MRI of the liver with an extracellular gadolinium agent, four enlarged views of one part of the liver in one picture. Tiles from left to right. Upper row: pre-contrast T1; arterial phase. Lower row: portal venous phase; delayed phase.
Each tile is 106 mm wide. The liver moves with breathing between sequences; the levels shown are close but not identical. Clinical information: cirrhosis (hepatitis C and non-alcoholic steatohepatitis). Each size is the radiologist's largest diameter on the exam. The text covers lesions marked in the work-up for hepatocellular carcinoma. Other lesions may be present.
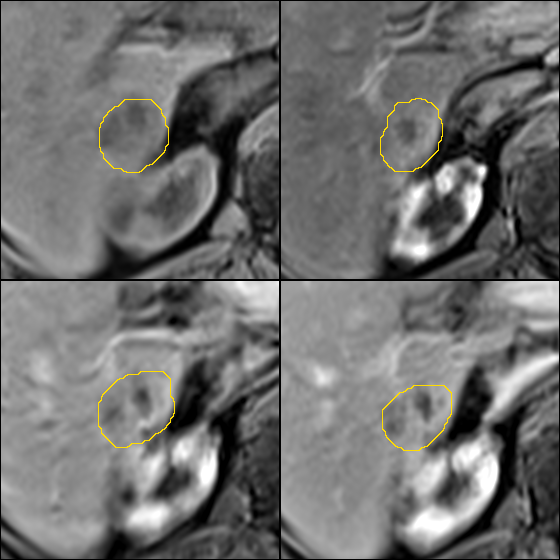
Reading: A lesion of 30 mm in segment 7 is seen. It has low signal on pre-contrast T1. It shows arterial phase hyperenhancement. It washes out in the portal venous phase and shows no capsule. It washes out in the delayed phase.
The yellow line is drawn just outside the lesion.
IMPRESSION: 30 mm segment 7 lesion. Major LI-RADS features recorded: arterial phase hyperenhancement and washout. Also recorded: fat in the lesion. LI-RADS category LR-5 (definitely HCC). Biopsy: well differentiated hepatocellular carcinoma.